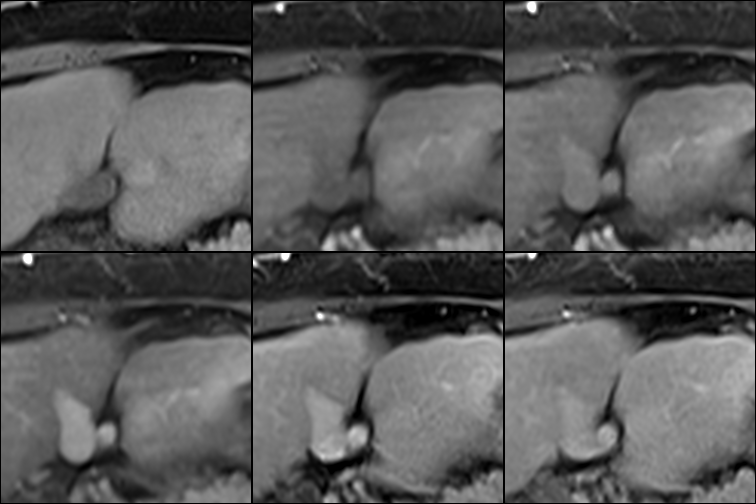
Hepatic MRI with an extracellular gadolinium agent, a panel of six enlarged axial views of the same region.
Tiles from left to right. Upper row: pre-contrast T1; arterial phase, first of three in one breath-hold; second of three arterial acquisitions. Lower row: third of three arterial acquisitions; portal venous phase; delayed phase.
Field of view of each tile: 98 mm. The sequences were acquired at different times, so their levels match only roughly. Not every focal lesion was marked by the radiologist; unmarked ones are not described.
There is a nodule of 1.6 cm in segment 3. It has nearly the same signal as the liver on pre-contrast T1. It is brighter than the liver in the arterial phase. It shows no washout in the portal venous phase and shows no capsule. It shows no washout in the delayed phase.
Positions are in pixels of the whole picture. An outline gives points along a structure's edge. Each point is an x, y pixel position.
Outline of the nodule on the delayed phase tile: 633,411 655,414 662,421 659,436 633,437 629,433 629,418. LR-4, probably HCC. The major features alone give LR-3; ancillary features allow a step up to LR-4. Biopsy showed moderately differentiated hepatocellular carcinoma.